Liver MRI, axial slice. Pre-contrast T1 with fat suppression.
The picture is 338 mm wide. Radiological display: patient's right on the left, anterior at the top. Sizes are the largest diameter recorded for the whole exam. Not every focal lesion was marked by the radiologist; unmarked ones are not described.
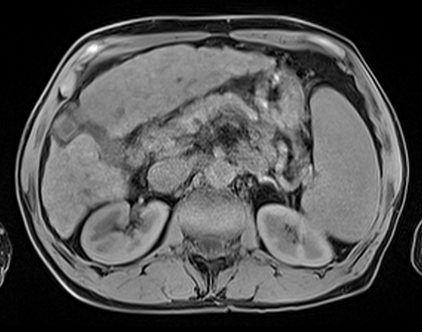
This image shows a 29 mm segment 5 lesion. It has nearly the same signal as the liver on pre-contrast T1.
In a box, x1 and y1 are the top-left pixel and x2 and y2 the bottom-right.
Position of the lesion: x1=69 y1=135 x2=98 y2=165. On the whole exam it was read as LR-5 (definitely HCC). Tissue diagnosis: well differentiated HCC.